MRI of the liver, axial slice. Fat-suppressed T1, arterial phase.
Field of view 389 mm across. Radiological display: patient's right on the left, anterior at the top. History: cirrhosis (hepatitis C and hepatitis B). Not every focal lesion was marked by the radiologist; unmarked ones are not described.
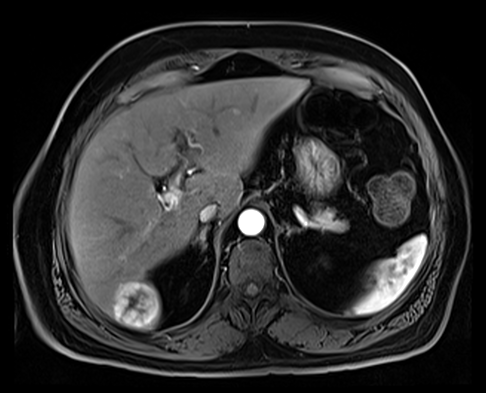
- Findings: This image shows a 50 mm lesion in segments 6 and 7. It is hyperenhancing in the arterial phase. A 14 mm segment 1 lesion is seen. It has nearly the same signal as the liver in the arterial phase. This slice passes off its center. Arterial phase hyperenhancement was recorded for this lesion but is not obvious on this image.
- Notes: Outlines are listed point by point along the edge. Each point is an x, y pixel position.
- Position: Outline of the lesion in segments 6 and 7: (125, 283) (145, 283) (153, 290) (157, 304) (156, 315) (144, 327) (131, 327) (128, 324) (121, 322) (114, 312) (114, 306) (117, 303) (117, 292) (121, 285). Outline of the lesion in segment 1: (230, 185) (233, 186) (233, 193) (228, 193) (228, 187).
- Impression: Whole exam. The lesion in segments 6 and 7: LR-5, HCC by imaging. The lesion in segment 1: LR-5, HCC by imaging.